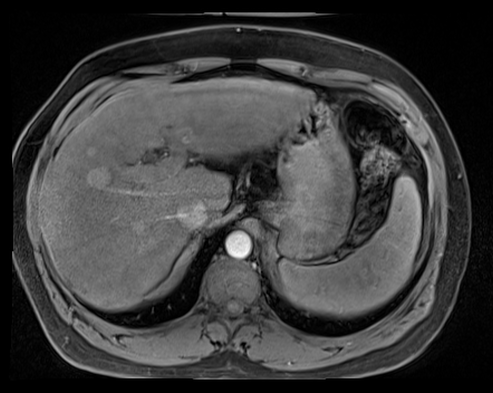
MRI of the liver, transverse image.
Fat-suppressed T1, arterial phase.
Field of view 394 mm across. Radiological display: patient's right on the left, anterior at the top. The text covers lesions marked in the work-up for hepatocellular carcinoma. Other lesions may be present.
Segment 8 lesion. It shows arterial phase hyperenhancement. Segment 5 lesion. It shows faint arterial phase hyperenhancement. This image shows an 11 mm segment 6 lesion. It enhances more than the liver in the arterial phase.
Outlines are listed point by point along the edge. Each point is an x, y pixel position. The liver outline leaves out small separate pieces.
The outline of the lesion in segment 8 runs through (95, 167) (104, 168) (109, 176) (111, 186) (106, 191) (86, 189) (82, 184) (84, 174) (88, 171) (89, 168) (92, 169). Outline of the lesion in segment 5: (89, 144) (96, 145) (97, 156) (88, 155) (87, 146). Outline of the lesion in segment 6: (135, 222) (142, 222) (144, 228) (141, 232) (136, 232) (134, 229) (133, 225).
The liver's border passes through (264, 79) (289, 82) (308, 94) (310, 96) (309, 114) (298, 127) (279, 140) (268, 145) (259, 146) (253, 150) (223, 153) (190, 153) (187, 156) (192, 161) (204, 163) (229, 176) (229, 199) (222, 209) (219, 221) (198, 231) (193, 236) (191, 244) (176, 262) (162, 290) (151, 298) (142, 300) (138, 303) (124, 304) (116, 307) (98, 307) (89, 300) (76, 294) (71, 288) (63, 283) (60, 280) (53, 264) (50, 244) (43, 233) (41, 213) (39, 210) (39, 196) (44, 184) (50, 178) (58, 165) (62, 152) (81, 127) (85, 123) (97, 117) (99, 114) (117, 105) (128, 96) (131, 96) (136, 92) (145, 92) (150, 88) (234, 86) (261, 83).